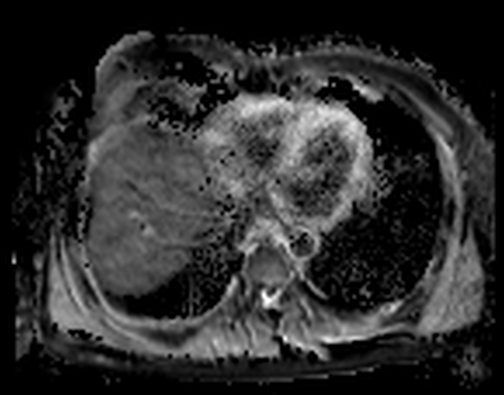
MRI abdomen, liver protocol, axial image.
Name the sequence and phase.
Apparent diffusion coefficient map.
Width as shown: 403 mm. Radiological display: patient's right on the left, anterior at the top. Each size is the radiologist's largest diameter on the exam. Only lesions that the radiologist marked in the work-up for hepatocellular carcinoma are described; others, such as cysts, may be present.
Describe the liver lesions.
No HCC was found on this exam. Background: cirrhosis.